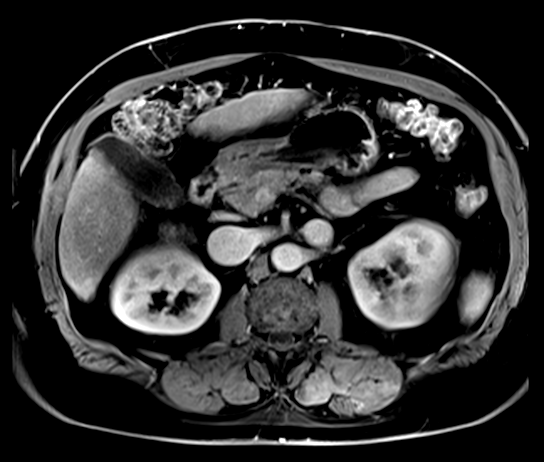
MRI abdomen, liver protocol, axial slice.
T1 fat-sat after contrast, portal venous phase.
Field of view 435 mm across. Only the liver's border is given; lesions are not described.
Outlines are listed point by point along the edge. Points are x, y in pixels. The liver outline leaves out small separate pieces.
Liver outline: 91,158 93,158 101,168 105,170 108,177 116,183 132,201 133,226 128,236 128,241 105,265 90,292 89,297 86,298 77,292 64,273 64,261 62,259 62,230 64,228 65,218 69,212 70,198 74,190 77,177 86,164 86,161. Another part of it: 285,91 304,91 305,99 289,113 280,117 266,120 255,127 243,128 241,130 234,130 227,133 197,132 193,128 193,125 208,113 244,99 252,94 256,94 258,92.